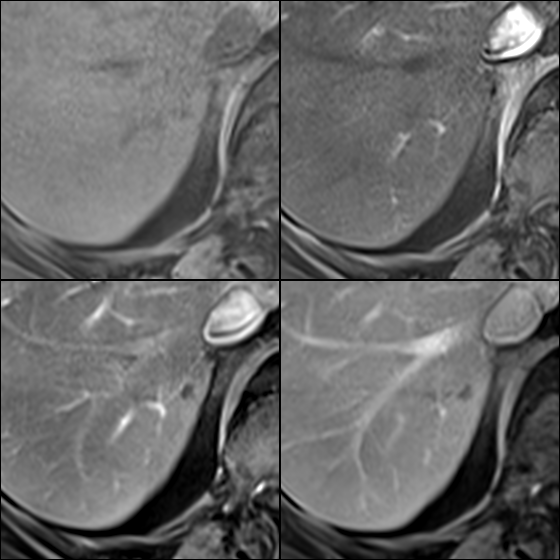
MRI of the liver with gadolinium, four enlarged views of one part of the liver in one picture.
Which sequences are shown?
Tiles from left to right. Upper row: pre-contrast T1; arterial phase. Lower row: portal venous phase; delayed phase.
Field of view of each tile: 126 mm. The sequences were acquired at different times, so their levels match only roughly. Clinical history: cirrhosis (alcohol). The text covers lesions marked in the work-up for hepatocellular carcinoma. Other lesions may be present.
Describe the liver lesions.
There is a 1.2 cm segment 6 lesion. It is visible on pre-contrast T1. It is about isointense to the liver in the arterial phase. It shows washout in the portal venous phase and is bordered by an enhancing capsule. It shows washout in the delayed phase. The radiologist also recorded arterial phase hyperenhancement, which is hard to see on these views.
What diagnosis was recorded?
Lesion of 1.2 cm in segment 6. Further features on the exam: fat in the lesion. LI-RADS category LR-5 (definitely HCC). Diagnosed as hepatocellular carcinoma on imaging. Also in view: a 1.3 cm lesion in segment 8 (LR-5, HCC by imaging).